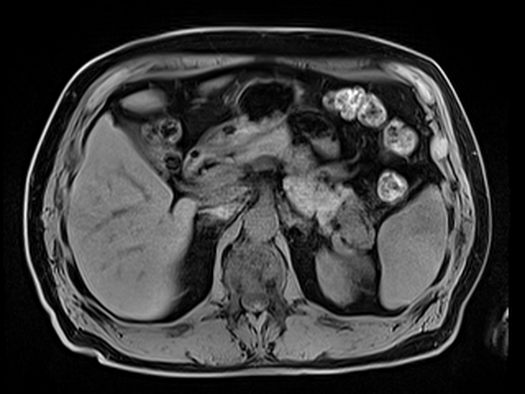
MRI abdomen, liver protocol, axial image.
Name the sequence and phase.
Unenhanced T1 fat-sat.
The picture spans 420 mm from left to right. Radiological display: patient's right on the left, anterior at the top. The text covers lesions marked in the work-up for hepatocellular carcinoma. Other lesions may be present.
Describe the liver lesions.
No HCC was found on this exam. Chronic liver disease without cirrhosis.